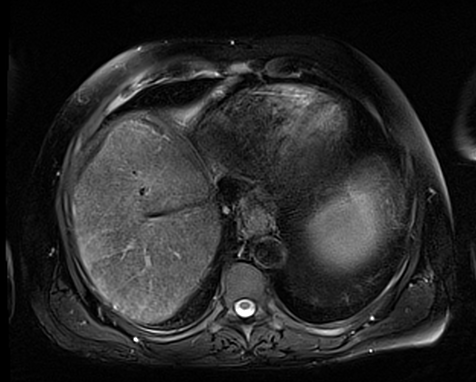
MRI of the liver, transverse image.
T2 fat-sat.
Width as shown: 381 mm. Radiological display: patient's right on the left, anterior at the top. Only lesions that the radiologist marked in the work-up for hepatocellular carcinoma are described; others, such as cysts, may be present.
- Findings: A 15 mm segment 8 lesion is seen. It has nearly the same signal as the liver on T2. It is cut away from its widest part here.
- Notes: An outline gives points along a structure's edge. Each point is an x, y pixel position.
- Position: Outline of the lesion: (77, 188) (82, 188) (84, 190) (84, 194) (81, 196) (76, 196).
- Impression: With all sequences, the radiologist's category is LI-RADS LR-5. Diagnosed as hepatocellular carcinoma on imaging.